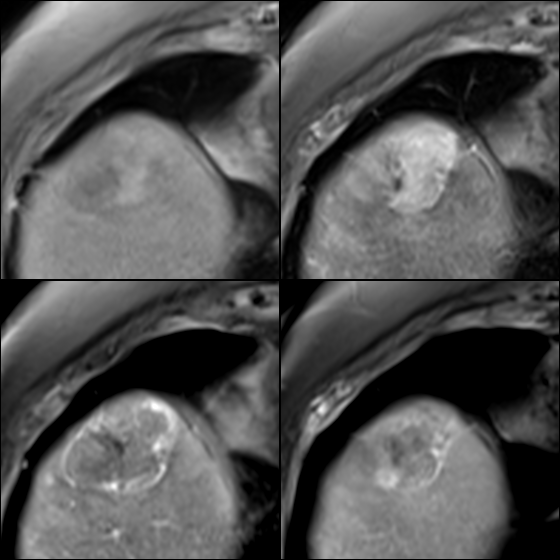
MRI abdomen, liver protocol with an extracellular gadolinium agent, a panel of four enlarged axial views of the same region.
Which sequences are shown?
Top row, left to right: pre-contrast T1; arterial phase. Bottom row: portal venous phase; delayed phase.
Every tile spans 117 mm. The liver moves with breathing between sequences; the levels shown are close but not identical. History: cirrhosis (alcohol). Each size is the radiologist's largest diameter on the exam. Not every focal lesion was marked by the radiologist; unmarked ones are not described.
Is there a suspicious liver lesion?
There is a 57 mm observation in segment VIII. It has nearly the same signal as the liver on pre-contrast T1. It shows arterial phase hyperenhancement. It washes out in the portal venous phase and has an enhancing capsule. It shows washout in the delayed phase.
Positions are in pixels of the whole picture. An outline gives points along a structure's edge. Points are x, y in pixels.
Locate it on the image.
Outline of the observation on the delayed phase tile: 429,402 445,405 457,414 454,443 430,484 422,489 391,489 354,481 348,475 345,460 350,449 368,431 390,417. On the arterial phase tile, the outline of the observation runs through 418,121 440,124 451,130 458,140 458,159 437,203 408,213 355,200 348,190 348,171 353,166 354,159 382,136.
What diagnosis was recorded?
57 mm observation in segment VIII. Major LI-RADS features recorded: arterial phase hyperenhancement, washout and an enhancing capsule. Further features on the exam: mosaic architecture and fat in the lesion. LI-RADS category LR-5 (definitely HCC). Diagnosed as hepatocellular carcinoma on imaging.